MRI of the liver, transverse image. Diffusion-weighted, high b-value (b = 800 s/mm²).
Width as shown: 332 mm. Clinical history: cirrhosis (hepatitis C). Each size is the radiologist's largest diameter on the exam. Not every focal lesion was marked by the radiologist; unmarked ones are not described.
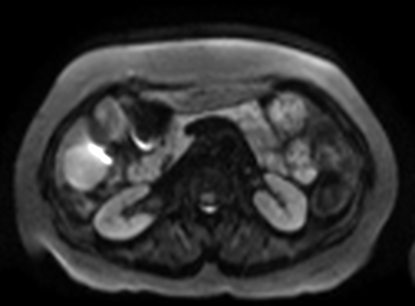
Description: 47 mm lesion in segment 5. It is markedly hyperintense on high b-value diffusion.
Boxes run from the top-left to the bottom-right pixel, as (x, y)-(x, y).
Bounding box of the lesion: (66, 144)-(111, 189).